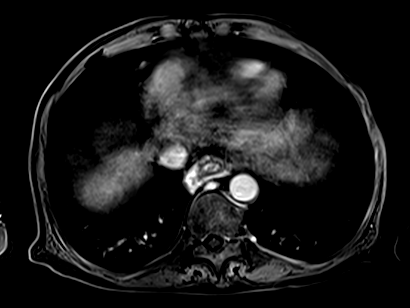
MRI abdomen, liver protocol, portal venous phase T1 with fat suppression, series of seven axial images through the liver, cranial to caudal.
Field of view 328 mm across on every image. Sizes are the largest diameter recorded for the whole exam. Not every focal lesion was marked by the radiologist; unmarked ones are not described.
(1/7)
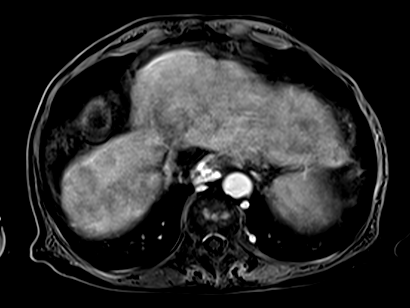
(2/7)
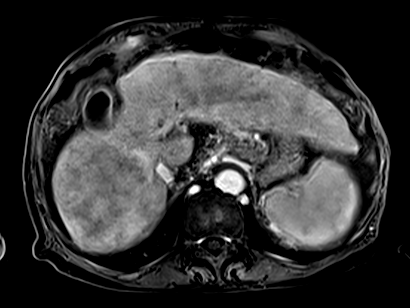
(3/7)
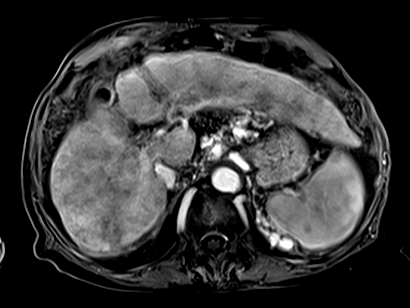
(4/7) A 1.3 cm segment VII lesion remains hyperintense to the liver in the portal venous phase without washout and shows no capsule.
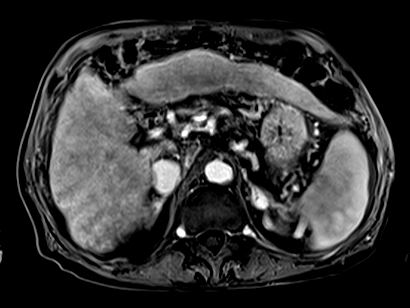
(5/7)
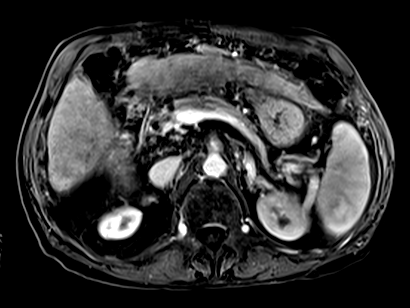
(6/7)
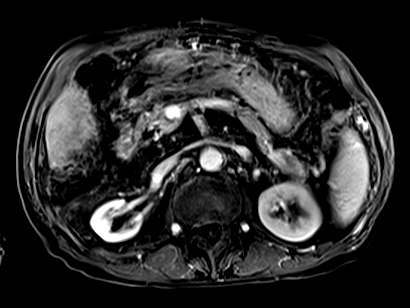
(7/7)
Conclusion: Marked on the whole exam (one): 1.3 cm segment VII lesion, LR-5, biopsy-proven HCC. Recorded pattern: single tumor; Barcelona criteria: very early stage. Background: cirrhosis. The radiologist recorded extensive cirrhotic distortion, a nodular contour and varices as a sign of portal hypertension.